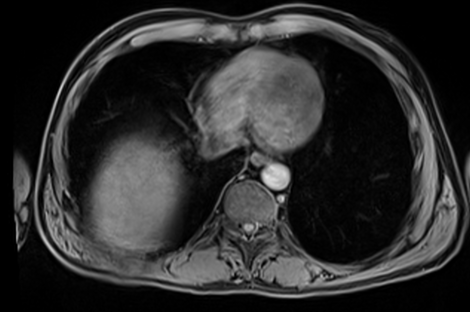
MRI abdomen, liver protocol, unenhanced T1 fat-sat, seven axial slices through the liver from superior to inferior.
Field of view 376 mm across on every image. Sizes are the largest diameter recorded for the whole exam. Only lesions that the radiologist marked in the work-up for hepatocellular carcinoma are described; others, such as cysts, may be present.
1.
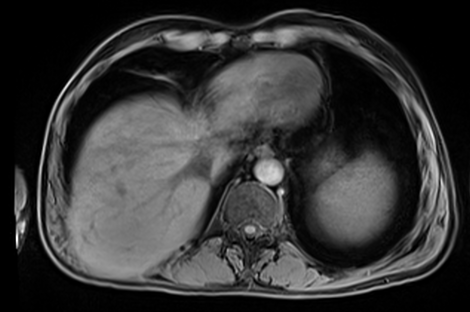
2.
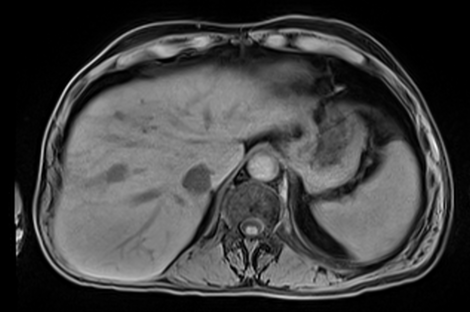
3.
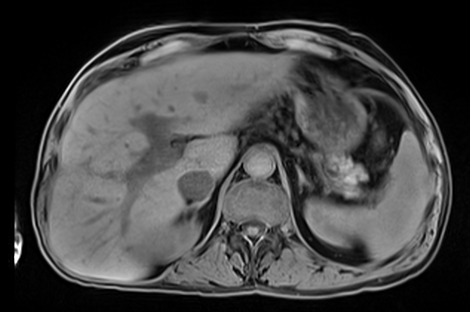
4.
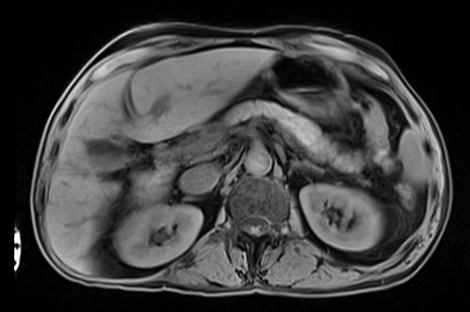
5.
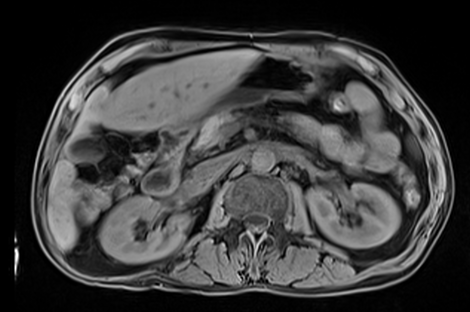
6.
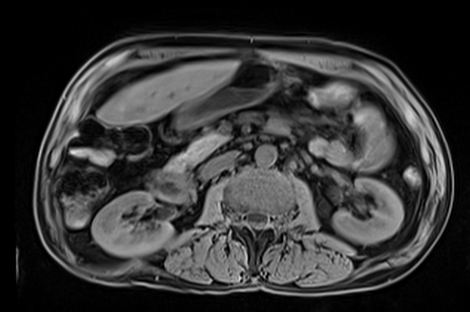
7.
{"impression": "This patient had no HCC. Background: cirrhosis."}